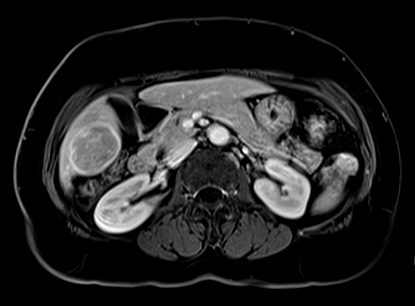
Hepatic MRI, axial image.
Fat-suppressed T1, delayed phase.
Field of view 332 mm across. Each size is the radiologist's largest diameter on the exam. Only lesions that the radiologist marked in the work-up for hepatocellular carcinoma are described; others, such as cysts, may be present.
Findings: A lesion of 47 mm in segment 5 is seen. It washes out in the delayed phase and is bordered by an enhancing capsule.
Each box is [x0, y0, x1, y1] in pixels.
Bounding box of the lesion: [71, 123, 119, 175].
Summary: Reading of the full exam: LI-RADS LR-5. Biopsy showed well differentiated hepatocellular carcinoma.